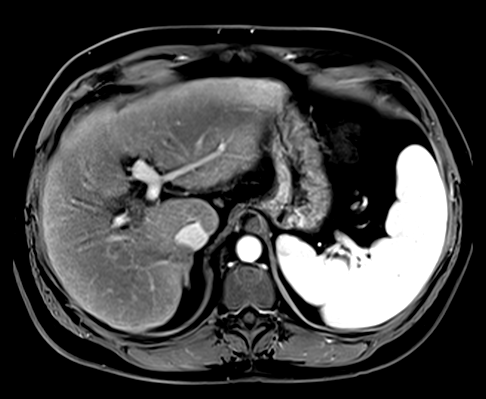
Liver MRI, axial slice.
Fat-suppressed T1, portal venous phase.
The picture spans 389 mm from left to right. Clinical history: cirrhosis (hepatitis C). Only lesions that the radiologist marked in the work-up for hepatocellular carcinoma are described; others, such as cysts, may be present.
This image shows a lesion of 29 mm in segment VII. It is partly darker than the liver in the portal venous phase (subtle washout) and is bordered by an enhancing capsule.
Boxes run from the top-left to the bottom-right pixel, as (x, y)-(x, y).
Position of the lesion: (107, 242)-(132, 268). With all sequences, the radiologist's category is LI-RADS LR-5. Diagnosed as hepatocellular carcinoma on imaging.